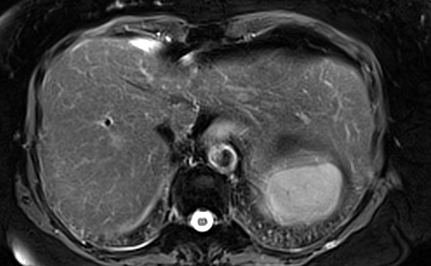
MRI of the liver with an extracellular gadolinium agent, six axial images at one level of the liver.
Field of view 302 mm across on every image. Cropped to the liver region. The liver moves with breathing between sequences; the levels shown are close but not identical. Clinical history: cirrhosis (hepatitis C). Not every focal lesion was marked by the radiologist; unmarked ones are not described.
1. T2 fat-sat. A 16 mm segment 8 observation is slightly brighter than the liver on T2.
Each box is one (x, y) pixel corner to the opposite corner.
Position of the observation: (113, 136) to (120, 148).
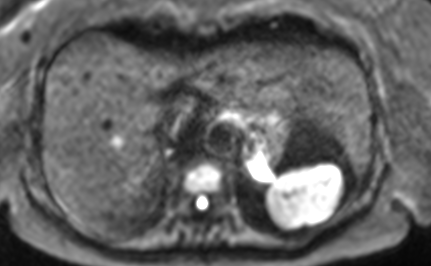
2. DWI at high b-value, b800. The observation has high signal on high b-value diffusion. Bounding box of the observation: (112, 136) to (123, 147).
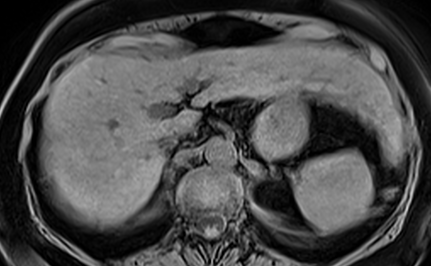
3. Fat-suppressed T1 before contrast. The observation is darker than the liver on pre-contrast T1. Position of the observation: (115, 138) to (124, 149).
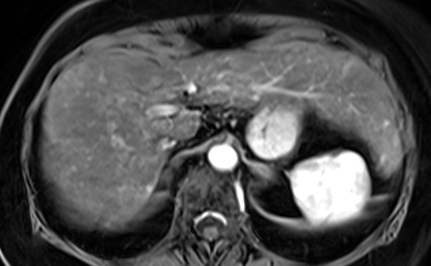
4. Fat-suppressed T1, arterial phase. The observation enhances more than the liver in the arterial phase. Bounding box of the observation: (112, 135) to (124, 149).
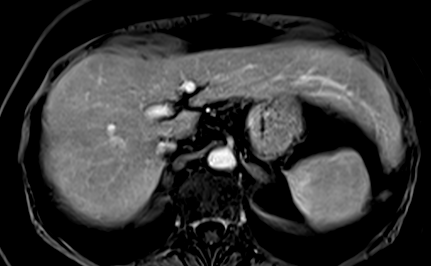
5. Portal venous phase T1 with fat suppression. The observation remains hyperintense to the liver in the portal venous phase without washout. Bounding box of the observation: (111, 138) to (124, 148).
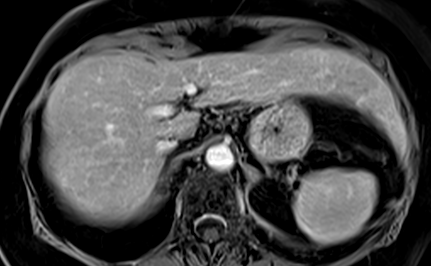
6. Fat-suppressed T1, delayed phase. The observation does not wash out in the delayed phase and is bordered by an enhancing capsule. Position of the observation: (111, 140) to (122, 151).
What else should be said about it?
It is cut away from its widest part on these views.
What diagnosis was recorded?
16 mm observation in segment 8. Major LI-RADS features recorded: arterial phase hyperenhancement and an enhancing capsule. Recorded diagnosis: HCC.